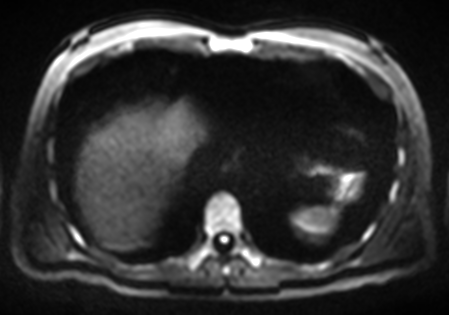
Liver MRI, DWI at high b-value, b800, series of seven axial images through the liver, cranial to caudal.
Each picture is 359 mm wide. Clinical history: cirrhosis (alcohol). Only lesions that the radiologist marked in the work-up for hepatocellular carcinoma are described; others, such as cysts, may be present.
(1/7)
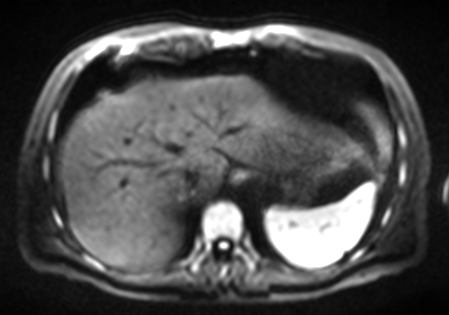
(2/7)
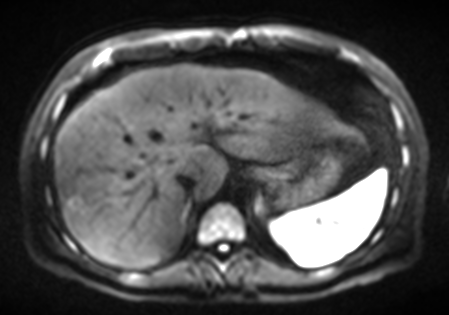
(3/7)
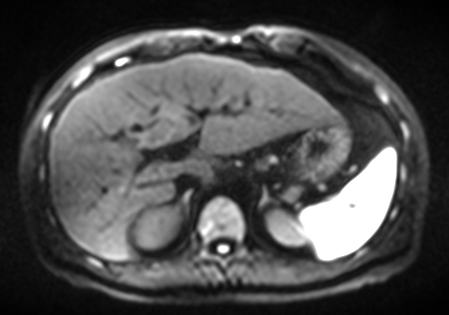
(4/7)
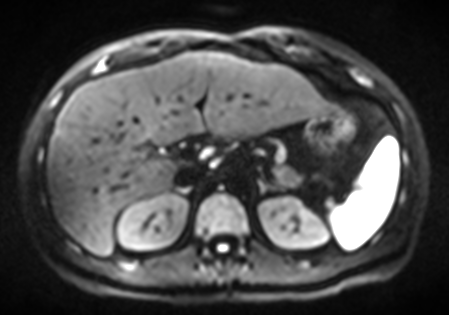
(5/7)
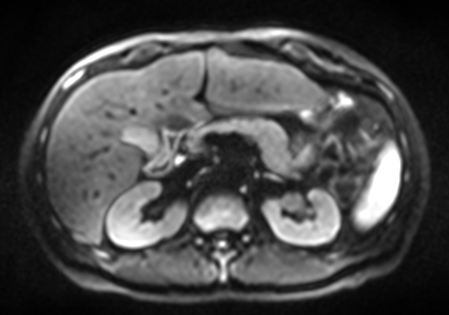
(6/7)
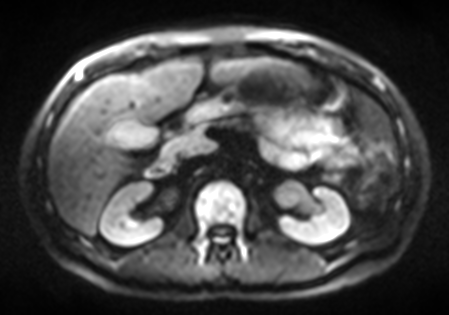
(7/7)
{"impression": "No HCC was found on this exam."}